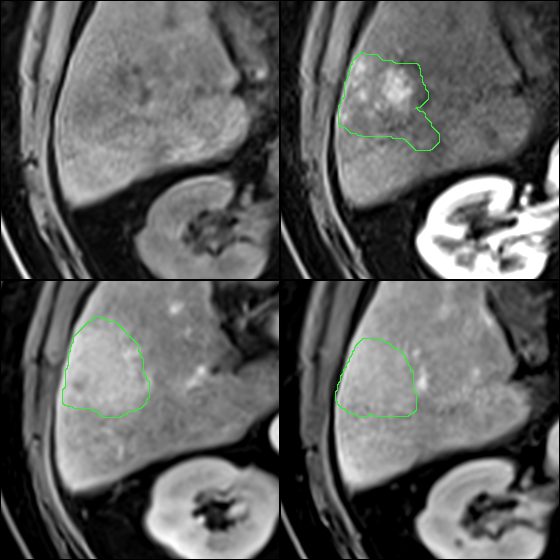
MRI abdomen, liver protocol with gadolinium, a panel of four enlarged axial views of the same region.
Tiles from left to right. Upper row: pre-contrast T1; arterial phase. Lower row: portal venous phase; delayed phase.
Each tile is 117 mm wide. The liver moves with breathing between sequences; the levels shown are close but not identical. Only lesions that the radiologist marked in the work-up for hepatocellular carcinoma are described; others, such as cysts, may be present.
Reading: There is a 63 mm lesion in segments 5, 6, 7 and 8. It shows arterial phase hyperenhancement. It remains hyperintense to the liver in the portal venous phase without washout and has no enhancing capsule. It remains hyperintense to the liver in the delayed phase without washout. It has no correlate on pre-contrast T1. It is cut away from its widest part on these views.
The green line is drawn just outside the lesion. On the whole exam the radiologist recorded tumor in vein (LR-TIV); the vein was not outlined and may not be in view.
IMPRESSION: 63 mm lesion in segments 5, 6, 7 and 8. Further features on the exam: mosaic architecture. Biopsy showed hepatocellular carcinoma.